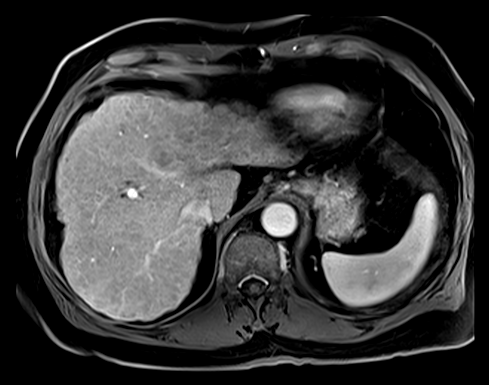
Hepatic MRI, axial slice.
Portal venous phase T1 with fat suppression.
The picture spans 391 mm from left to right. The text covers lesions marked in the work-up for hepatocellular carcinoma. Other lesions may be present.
Description: There is a 31 mm lesion in segment 4. It washes out in the portal venous phase and has an enhancing capsule.
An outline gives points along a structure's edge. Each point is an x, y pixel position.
The outline of the lesion runs through (159, 142) (166, 142) (177, 154) (178, 165) (174, 172) (157, 171) (148, 162) (148, 148) (151, 145).
Conclusion: Reading of the full exam: LI-RADS LR-5. Diagnosed as hepatocellular carcinoma on imaging.